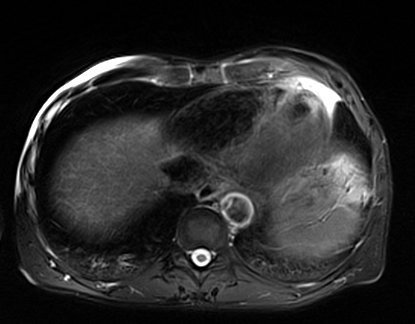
Liver MRI, axial image.
Fat-suppressed T2.
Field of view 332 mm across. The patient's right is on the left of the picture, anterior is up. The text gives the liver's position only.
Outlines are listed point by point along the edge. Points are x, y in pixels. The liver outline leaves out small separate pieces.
The liver's border passes through (123, 118) (158, 118) (160, 142) (167, 156) (160, 158) (154, 164) (158, 172) (166, 178) (166, 183) (164, 183) (160, 189) (149, 195) (137, 207) (123, 216) (104, 222) (81, 221) (70, 215) (63, 206) (59, 186) (59, 175) (62, 170) (63, 162) (71, 148) (83, 135) (102, 124) (107, 124) (114, 120) (121, 120).